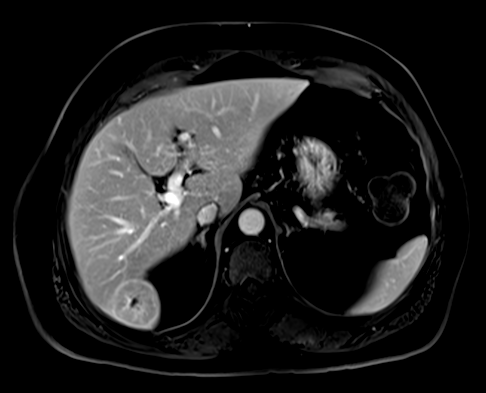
MRI abdomen, liver protocol, axial image.
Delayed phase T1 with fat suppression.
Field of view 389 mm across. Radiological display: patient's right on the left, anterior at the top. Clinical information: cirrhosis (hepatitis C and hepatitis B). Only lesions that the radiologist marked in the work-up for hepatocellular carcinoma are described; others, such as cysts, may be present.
Findings: Observation of 50 mm in segments 6 and 7. It shows no washout in the delayed phase and is bordered by an enhancing capsule.
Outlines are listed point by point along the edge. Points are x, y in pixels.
Outline of the observation: 127,282 140,282 148,286 153,292 159,304 155,322 134,327 120,321 114,316 115,296 118,290.
Summary: With all sequences, the radiologist's category is LI-RADS LR-5. Diagnosed as hepatocellular carcinoma on imaging.